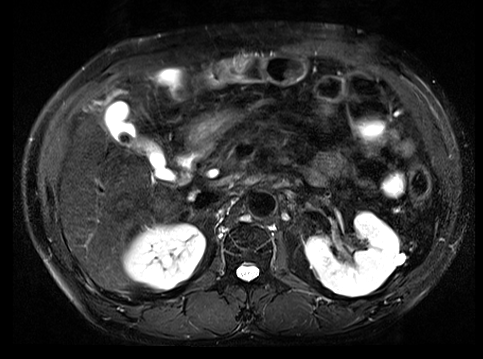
Hepatic MRI, axial image.
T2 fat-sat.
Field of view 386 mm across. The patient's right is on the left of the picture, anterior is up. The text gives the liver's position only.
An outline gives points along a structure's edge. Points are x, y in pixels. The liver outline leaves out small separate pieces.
Liver outline: (89, 120) (99, 121) (104, 138) (107, 144) (114, 151) (129, 155) (138, 161) (146, 171) (148, 181) (152, 188) (166, 189) (172, 195) (171, 210) (166, 216) (139, 219) (133, 222) (124, 232) (118, 246) (118, 269) (122, 279) (118, 282) (108, 280) (95, 271) (74, 247) (68, 232) (65, 208) (66, 187) (72, 161) (73, 143) (82, 121).